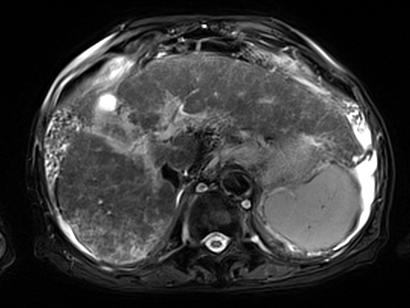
MRI of the liver, axial slice.
T2 with fat suppression.
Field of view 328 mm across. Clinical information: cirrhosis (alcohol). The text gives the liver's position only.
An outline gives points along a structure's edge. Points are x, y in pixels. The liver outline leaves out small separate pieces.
The outline of the liver runs through (202, 55) (225, 55) (236, 60) (246, 61) (307, 90) (330, 105) (348, 123) (361, 149) (357, 152) (339, 150) (319, 141) (316, 136) (300, 132) (292, 135) (265, 135) (240, 130) (240, 135) (230, 135) (228, 133) (213, 133) (213, 126) (189, 129) (186, 133) (193, 142) (193, 151) (187, 160) (187, 165) (179, 170) (173, 165) (165, 164) (160, 174) (160, 179) (169, 185) (170, 209) (158, 237) (144, 249) (131, 255) (100, 254) (90, 250) (74, 234) (62, 207) (63, 160) (74, 143) (78, 132) (95, 116) (120, 113) (126, 103) (124, 87) (135, 76) (153, 64).